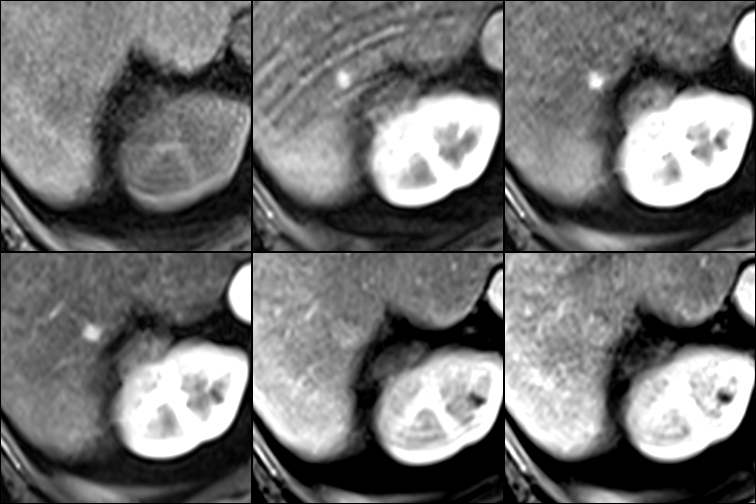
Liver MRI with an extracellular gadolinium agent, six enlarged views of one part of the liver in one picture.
Tiles from left to right. Upper row: pre-contrast T1; first of three arterial acquisitions; arterial phase, second of three in one breath-hold. Lower row: third of three arterial acquisitions; portal venous phase; delayed phase.
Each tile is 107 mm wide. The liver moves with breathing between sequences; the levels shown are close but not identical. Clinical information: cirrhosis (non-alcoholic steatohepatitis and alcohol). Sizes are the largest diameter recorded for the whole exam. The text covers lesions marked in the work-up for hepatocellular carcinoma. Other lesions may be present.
- Findings: A 12 mm lesion in segment 6 is seen. It is hyperenhancing in the arterial phase. It has nearly the same signal as the liver in the portal venous phase and has no enhancing capsule. It is about isointense to the liver in the delayed phase. It has no correlate on pre-contrast T1. Washout was recorded for this lesion and is subtle at most on these views.
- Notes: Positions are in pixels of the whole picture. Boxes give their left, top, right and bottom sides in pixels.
- Position: On the third arterial phase tile, the lesion lies within left=82, top=323, right=101, bottom=344. On the portal venous phase tile, the lesion lies within left=332, top=321, right=355, bottom=341.
- Impression: 12 mm lesion in segment 6. Major LI-RADS features recorded: arterial phase hyperenhancement and washout. LR-5 (definitely HCC). HCC by imaging criteria.